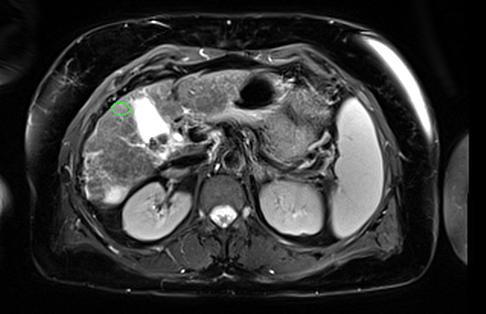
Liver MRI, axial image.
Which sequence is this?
T2 fat-sat.
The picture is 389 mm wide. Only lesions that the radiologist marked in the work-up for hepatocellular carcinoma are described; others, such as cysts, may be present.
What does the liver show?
This image shows a lesion of 13 mm in segment 5. It is slightly brighter than the liver on T2.
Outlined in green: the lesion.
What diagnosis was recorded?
On the whole exam it was read as LR-4 (probably HCC). Biopsy showed well differentiated hepatocellular carcinoma.